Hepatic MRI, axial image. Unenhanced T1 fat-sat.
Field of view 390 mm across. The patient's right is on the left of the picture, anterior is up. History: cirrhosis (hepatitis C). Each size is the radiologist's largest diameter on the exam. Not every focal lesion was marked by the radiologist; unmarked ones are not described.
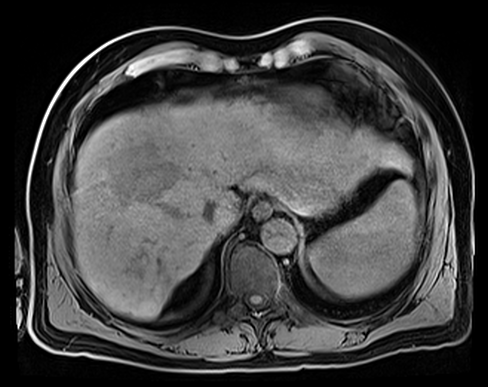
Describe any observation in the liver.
This image shows a 70 mm mass in segment VIII. It is hypointense on pre-contrast T1.
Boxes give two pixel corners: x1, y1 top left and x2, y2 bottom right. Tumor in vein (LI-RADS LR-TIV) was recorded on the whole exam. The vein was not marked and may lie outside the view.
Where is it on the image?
Position of the mass: x1=110 y1=144 x2=178 y2=199.
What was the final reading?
Recorded as hepatocellular carcinoma.